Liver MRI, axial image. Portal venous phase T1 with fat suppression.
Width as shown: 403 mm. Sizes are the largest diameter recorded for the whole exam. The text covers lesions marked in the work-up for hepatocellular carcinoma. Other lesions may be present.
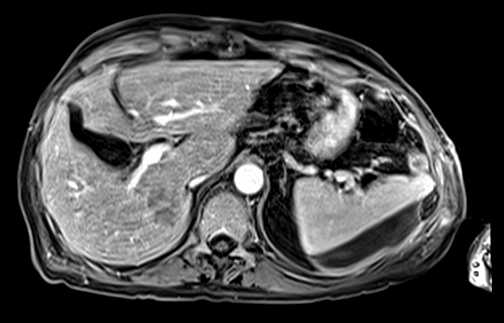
Reading: There is a 35 mm lesion in segment 7. It washes out in the portal venous phase and has an enhancing capsule.
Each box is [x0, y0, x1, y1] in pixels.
Bounding box of the lesion: [141, 186, 184, 225].
Impression: With all sequences, the radiologist's category is LI-RADS category LR-5 (definitely HCC). Tissue diagnosis: well differentiated HCC.